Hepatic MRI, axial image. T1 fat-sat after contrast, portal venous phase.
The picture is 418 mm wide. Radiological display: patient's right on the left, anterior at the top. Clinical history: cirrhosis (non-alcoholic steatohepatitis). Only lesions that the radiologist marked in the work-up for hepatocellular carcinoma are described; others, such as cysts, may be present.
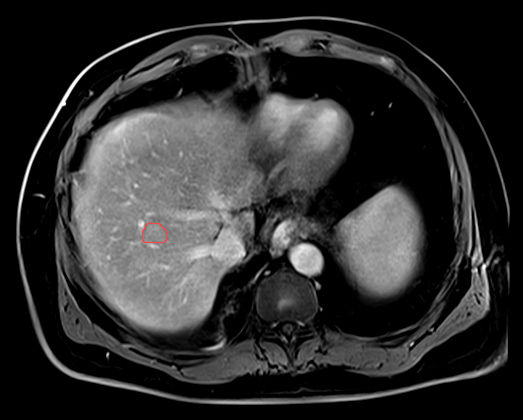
Description: There is a 26 mm lesion in segment 8. It shows no washout in the portal venous phase and shows no capsule. It is cut away from its widest part here.
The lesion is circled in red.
Summary: With all sequences, the radiologist's category is LR-3 (intermediate probability of malignancy). Recorded as a presumed dysplastic nodule; not diagnosed as HCC.